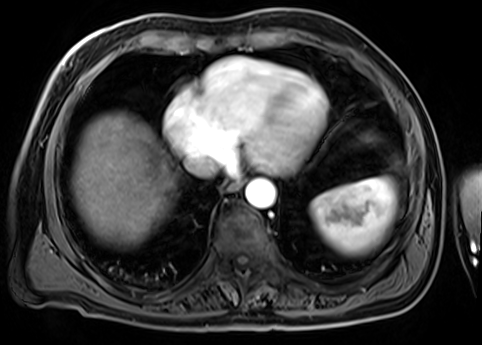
Liver MRI, fat-suppressed T1, arterial phase, seven axial slices through the liver from superior to inferior.
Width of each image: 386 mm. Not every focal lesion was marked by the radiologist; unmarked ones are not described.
(1/7)
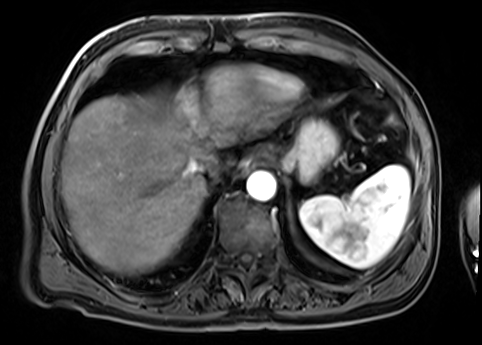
(2/7)
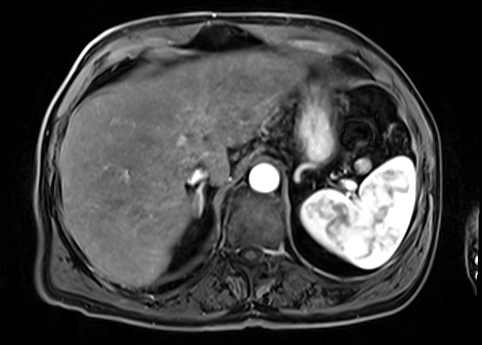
(3/7)
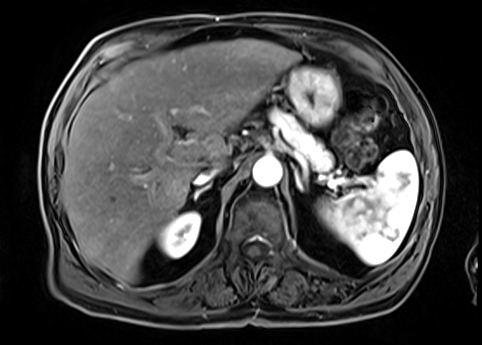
(4/7)
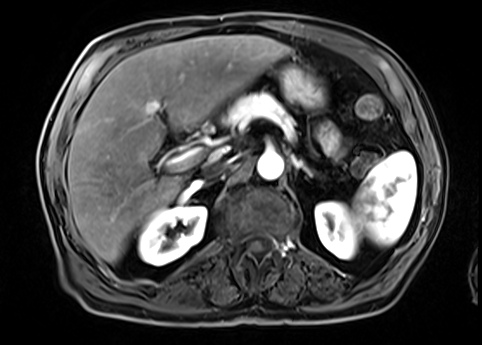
(5/7)
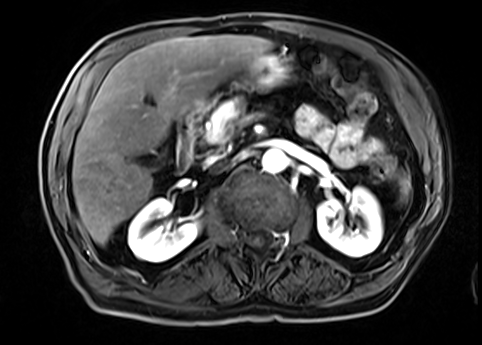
(6/7)
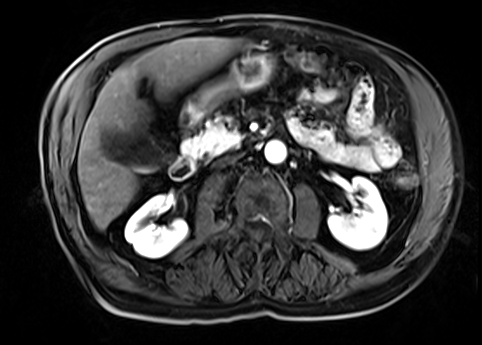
(7/7)
No HCC was found on this exam. Background: cirrhosis.